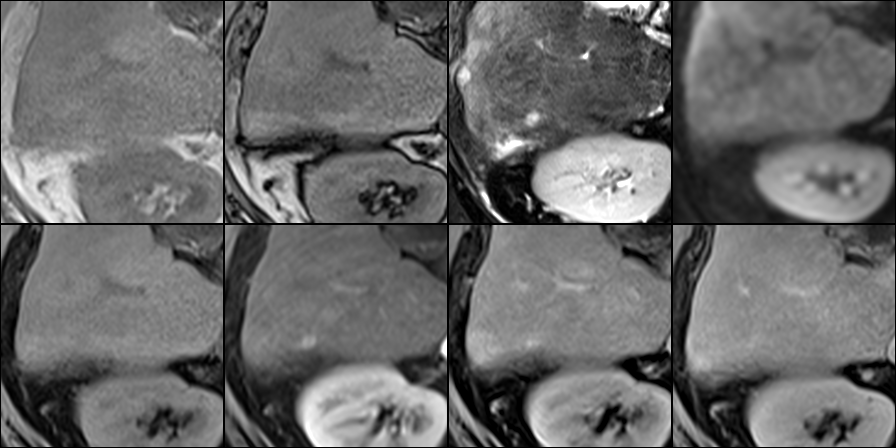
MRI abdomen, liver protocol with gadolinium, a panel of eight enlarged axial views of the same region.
Top row, left to right: in-phase T1; opposed-phase T1; fat-suppressed T2; high-b DWI. Bottom row: pre-contrast T1; arterial phase; portal venous phase; delayed phase.
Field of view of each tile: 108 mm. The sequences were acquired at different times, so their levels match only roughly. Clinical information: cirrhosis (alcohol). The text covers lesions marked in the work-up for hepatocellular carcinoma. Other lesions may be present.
There is a 10 mm segment VI lesion. It is hyperintense on T2. It is brighter than the liver in the arterial phase. It remains hyperintense to the liver in the portal venous phase without washout and has no enhancing capsule. It does not wash out in the delayed phase. It cannot be told from the liver on high b-value diffusion or on pre-contrast T1.
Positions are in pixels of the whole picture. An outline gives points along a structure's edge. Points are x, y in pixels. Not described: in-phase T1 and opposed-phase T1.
Outline of the lesion on the portal venous phase tile: 530,338 535,338 538,342 534,347 527,344. LI-RADS category LR-2 (probably benign). Recorded as a hemangioma.